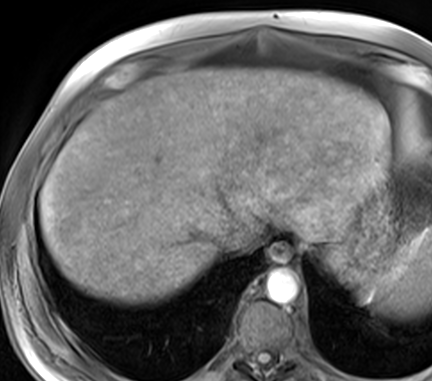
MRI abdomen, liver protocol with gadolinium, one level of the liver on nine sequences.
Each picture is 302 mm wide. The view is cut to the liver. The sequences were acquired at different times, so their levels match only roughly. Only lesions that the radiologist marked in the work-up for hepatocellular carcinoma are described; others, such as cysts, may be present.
1. Fat-suppressed T1 before contrast. The 2.8 cm segment II lesion is not visible on pre-contrast T1.
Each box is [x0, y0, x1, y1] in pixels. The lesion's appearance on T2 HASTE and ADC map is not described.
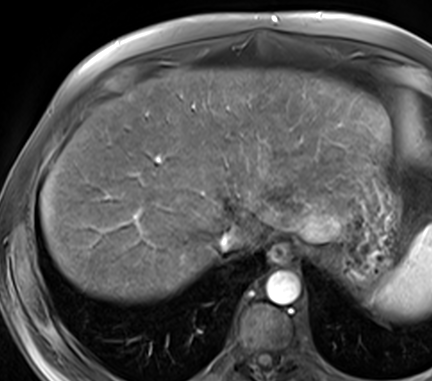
2. Arterial phase T1 with fat suppression. The lesion is hyperenhancing in the arterial phase. Position of the lesion: [297, 215, 341, 241].
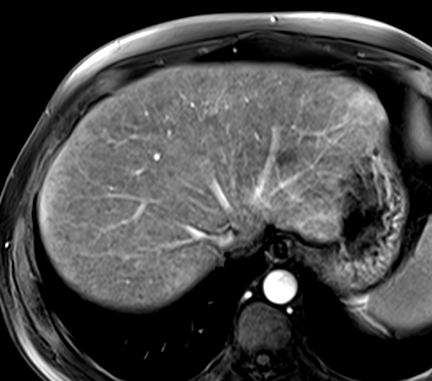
3. Fat-suppressed T1, portal venous phase. The lesion has nearly the same signal as the liver in the portal venous phase and is bordered by an enhancing capsule. The lesion lies within [301, 218, 336, 237].
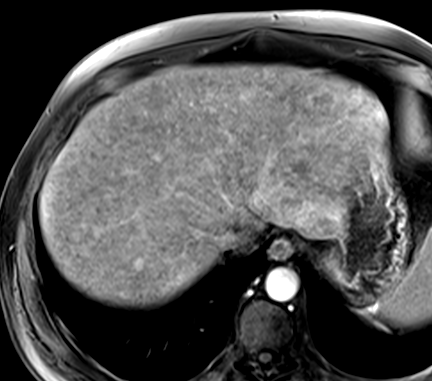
4. T1 fat-sat after contrast, delayed phase. The lesion shows washout in the delayed phase. The lesion lies within [300, 217, 337, 236].
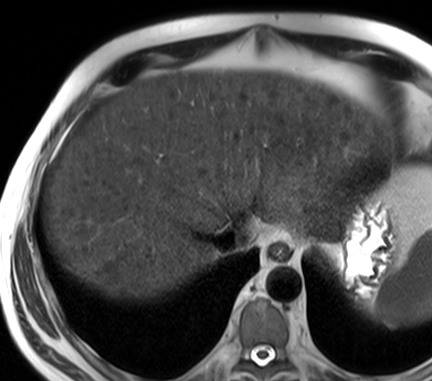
5. Single-shot T2 without fat suppression.
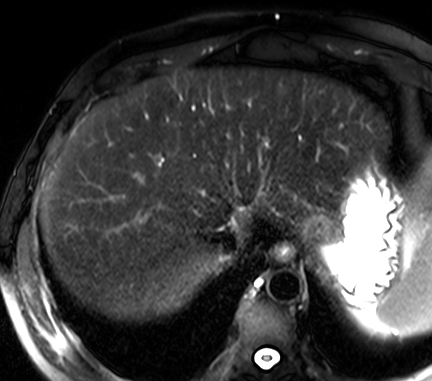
6. Fat-suppressed T2. The lesion is hyperintense on T2. Position of the lesion: [303, 215, 334, 241].
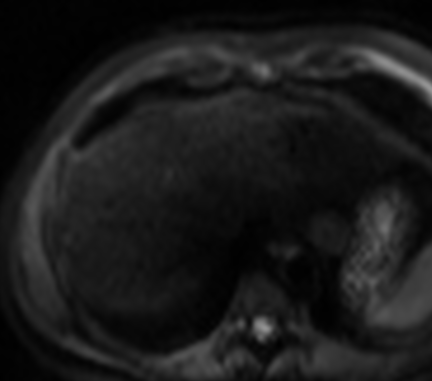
7. Diffusion-weighted, low b-value (b = 50). Position of the lesion: [314, 214, 341, 231].
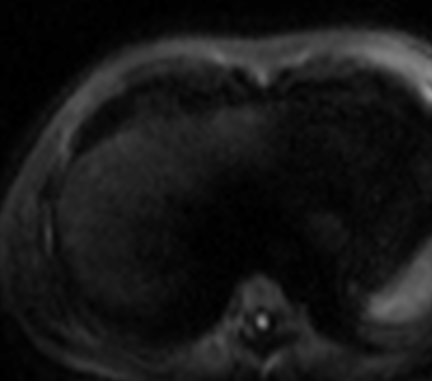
8. Diffusion-weighted, high b-value, b800. The lesion is much brighter than the liver on high b-value diffusion. The lesion lies within [314, 214, 341, 231].
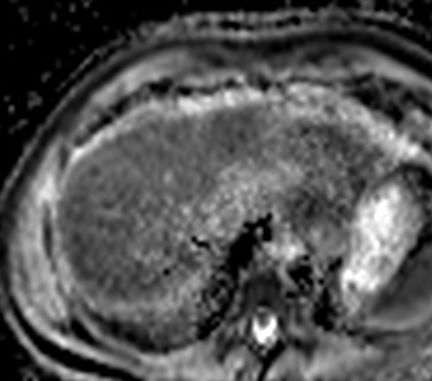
9. Apparent diffusion coefficient map.
LR-5, definitely HCC. Diagnosed as hepatocellular carcinoma on imaging.